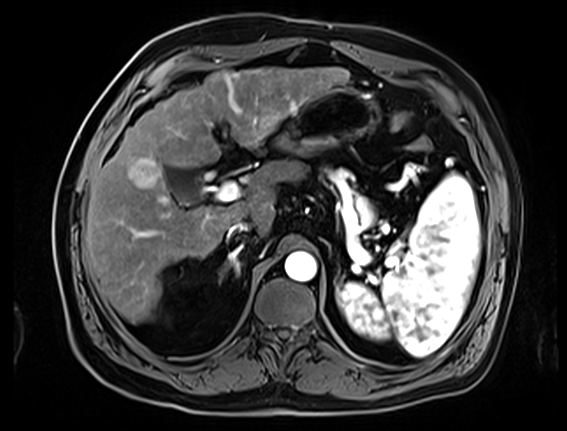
MRI abdomen, liver protocol, axial slice.
T1 fat-sat after contrast, arterial phase.
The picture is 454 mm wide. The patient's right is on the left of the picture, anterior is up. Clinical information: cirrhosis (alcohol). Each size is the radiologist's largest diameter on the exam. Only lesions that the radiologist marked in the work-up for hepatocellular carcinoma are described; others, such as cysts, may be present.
{"findings": "This image shows a 4.8 cm observation in segment 5. It is hyperenhancing in the arterial phase. It is cut away from its widest part here.",
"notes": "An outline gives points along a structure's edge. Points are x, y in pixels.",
"position": "Outline of the observation: 141,157 151,159 157,165 159,170 159,176 153,188 142,188 140,186 135,186 128,176 130,165.", "impression": "On the whole exam it was read as LI-RADS LR-5. Tissue diagnosis: well differentiated HCC."}